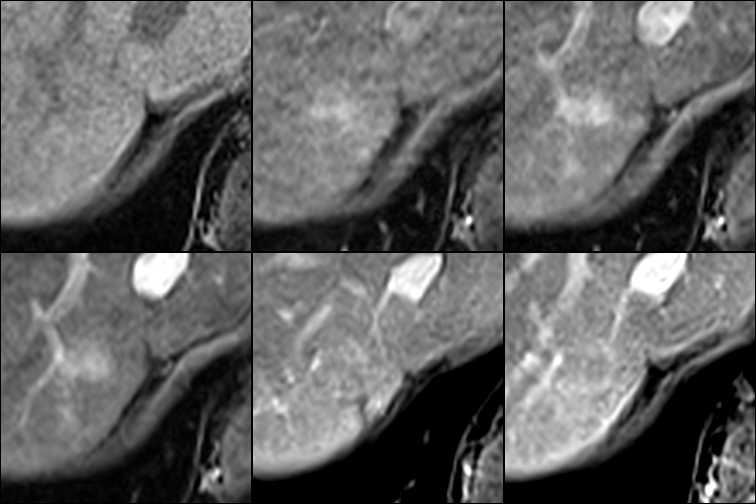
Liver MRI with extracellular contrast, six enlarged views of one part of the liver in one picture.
Tiles from left to right. Upper row: pre-contrast T1; first of three arterial acquisitions; arterial phase, second of three in one breath-hold. Lower row: arterial phase, third of three in one breath-hold; portal venous phase; delayed phase.
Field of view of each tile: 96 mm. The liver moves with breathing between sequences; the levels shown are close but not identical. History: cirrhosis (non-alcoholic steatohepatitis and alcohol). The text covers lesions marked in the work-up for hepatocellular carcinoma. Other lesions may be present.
Description: There is a 2.8 cm observation in segment VII. It is hyperenhancing in the arterial phase. It is partly darker than the liver in the portal venous phase (subtle washout) and has no enhancing capsule. It is partly darker than the liver in the delayed phase (subtle washout). It has no correlate on pre-contrast T1. These views pass off its widest part.
Summary: 2.8 cm observation in segment VII. LR-5 (definitely HCC). Biopsy showed well differentiated hepatocellular carcinoma.